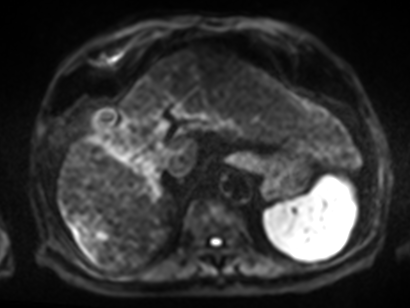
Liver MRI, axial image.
DWI at high b-value (b = 800).
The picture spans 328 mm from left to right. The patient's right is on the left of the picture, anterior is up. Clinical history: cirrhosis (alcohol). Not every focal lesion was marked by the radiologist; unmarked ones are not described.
A 13 mm lesion in segment 7 is seen. It is hyperintense on high b-value diffusion.
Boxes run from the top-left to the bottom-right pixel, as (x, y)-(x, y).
The lesion lies within (96, 232)-(109, 240).